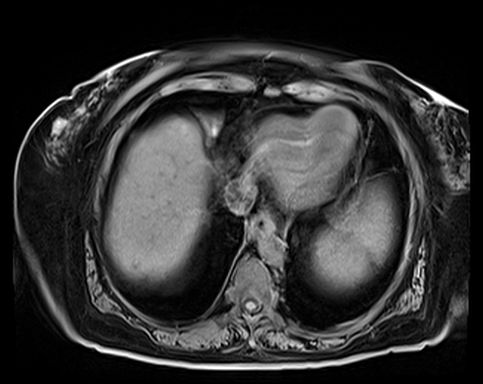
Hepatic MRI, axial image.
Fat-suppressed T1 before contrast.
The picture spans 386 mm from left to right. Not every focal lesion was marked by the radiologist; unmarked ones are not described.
Reading: This image shows a 1.2 cm lesion in segment 7. It is hypointense on pre-contrast T1.
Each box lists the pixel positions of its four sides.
The lesion lies within left=133, top=258, right=140, bottom=270.